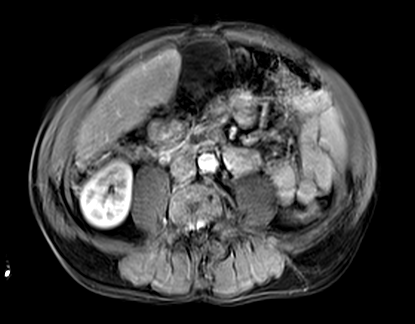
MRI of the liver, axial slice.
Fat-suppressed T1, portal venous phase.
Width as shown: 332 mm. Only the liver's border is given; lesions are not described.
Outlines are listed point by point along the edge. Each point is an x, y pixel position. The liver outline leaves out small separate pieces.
The liver's border passes through 168,51 173,51 177,56 177,66 175,68 172,82 165,96 159,101 154,101 147,105 140,112 134,123 125,129 120,129 101,148 98,148 80,168 75,155 77,152 81,129 96,105 112,89 115,88 132,69 139,65 150,63.